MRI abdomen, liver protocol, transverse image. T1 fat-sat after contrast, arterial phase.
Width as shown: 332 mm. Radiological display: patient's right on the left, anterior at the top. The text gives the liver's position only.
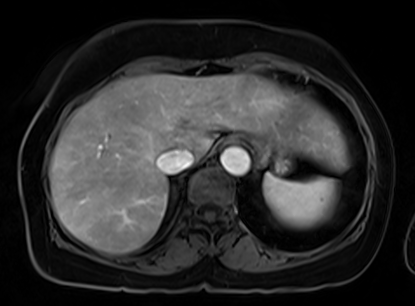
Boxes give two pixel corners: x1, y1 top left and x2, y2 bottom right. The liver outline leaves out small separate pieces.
The liver lies within x1=52 y1=77 x2=350 y2=252.